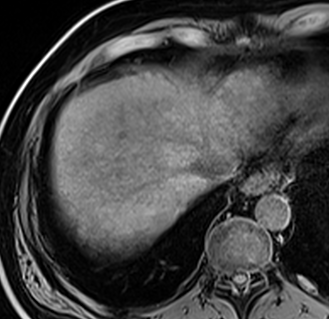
MRI abdomen, liver protocol with gadolinium, eight axial images at one level of the liver.
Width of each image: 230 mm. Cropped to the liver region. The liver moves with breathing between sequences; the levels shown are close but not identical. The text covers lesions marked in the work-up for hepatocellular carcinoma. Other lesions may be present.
1. Fat-suppressed T1 before contrast. A nodule of 12 mm in segment 4 is darker than the liver on pre-contrast T1.
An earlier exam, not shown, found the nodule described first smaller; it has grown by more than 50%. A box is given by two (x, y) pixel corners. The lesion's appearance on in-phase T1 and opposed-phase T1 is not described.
Bounding box of the nodule in segment 4: (159, 98)-(173, 112).
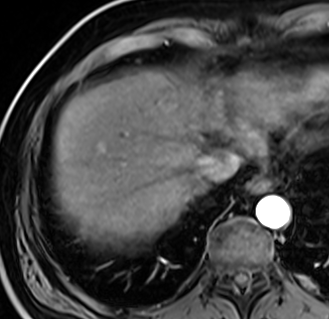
2. T1 fat-sat after contrast, arterial phase. The nodule in segment 4 enhances slightly more than the liver in the arterial phase. The nodule in segment 4 lies within (160, 95)-(177, 112).
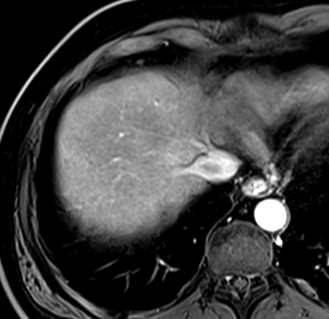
3. Portal venous phase T1 with fat suppression. The nodule in segment 4 has nearly the same signal as the liver in the portal venous phase. The nodule in segment 4 lies within (164, 98)-(175, 111).
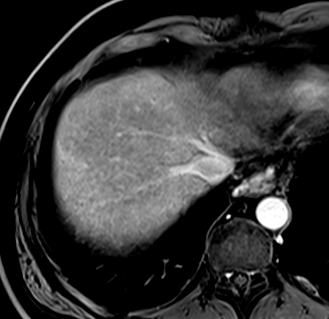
4. Delayed phase T1 with fat suppression. The nodule in segment 4 has nearly the same signal as the liver in the delayed phase and has an enhancing capsule. Bounding box of the nodule in segment 4: (160, 96)-(171, 106).
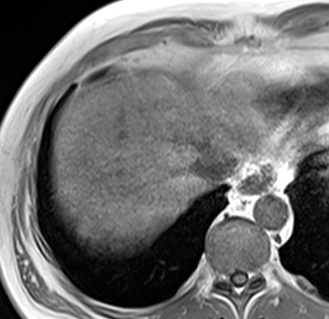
5. T1 in-phase.
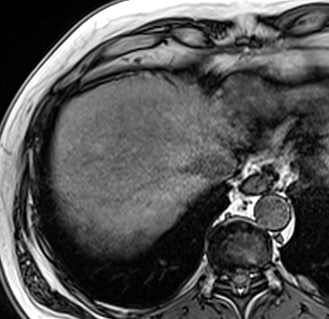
6. Opposed-phase T1.
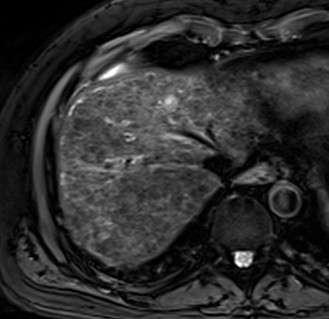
7. Fat-suppressed T2. The nodule in segment 4 is brighter than the liver on T2. Bounding box of the nodule in segment 4: (163, 96)-(178, 110).
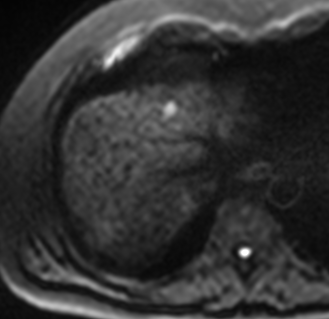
8. DWI at high b-value (b = 800). The nodule in segment 4 is brighter than the liver on high b-value diffusion. Position of the nodule in segment 4: (164, 101)-(175, 117).
The radiologist also recorded washout, which is at most subtle on these images. Major features: arterial phase hyperenhancement, washout, an enhancing capsule and threshold growth. LI-RADS category LR-5 (definitely HCC). HCC by imaging criteria. Another marked finding is a 9 mm nodule in segment 8 (LR-3, presumed dysplastic nodule).